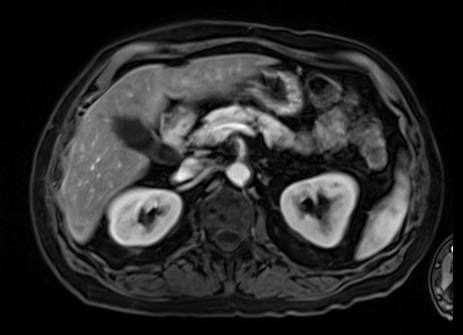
Liver MRI, axial image.
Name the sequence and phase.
T1 fat-sat after contrast, arterial phase.
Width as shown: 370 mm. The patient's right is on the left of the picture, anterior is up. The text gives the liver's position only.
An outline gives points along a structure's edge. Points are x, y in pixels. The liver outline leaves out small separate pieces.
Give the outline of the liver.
Liver outline: (233, 53) (253, 54) (262, 61) (249, 74) (238, 80) (224, 84) (204, 96) (167, 97) (163, 101) (157, 117) (142, 113) (130, 113) (126, 114) (121, 119) (129, 140) (137, 150) (141, 167) (146, 175) (125, 185) (116, 193) (105, 209) (88, 241) (84, 242) (78, 238) (66, 220) (63, 212) (64, 159) (71, 135) (84, 113) (112, 85) (123, 80) (138, 69) (175, 65) (202, 58).